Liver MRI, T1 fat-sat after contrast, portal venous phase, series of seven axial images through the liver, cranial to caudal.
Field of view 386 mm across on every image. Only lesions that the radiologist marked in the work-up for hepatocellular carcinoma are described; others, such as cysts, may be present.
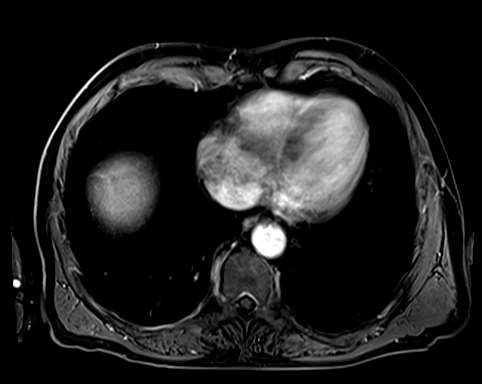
Image 1 of 7
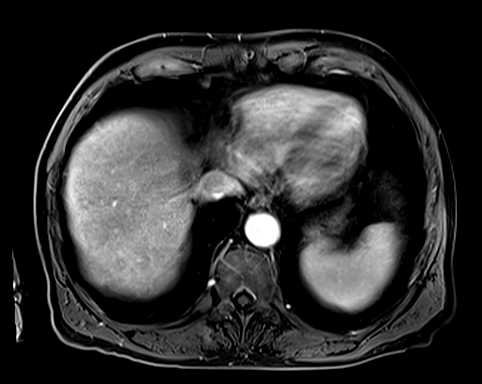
Image 2 of 7
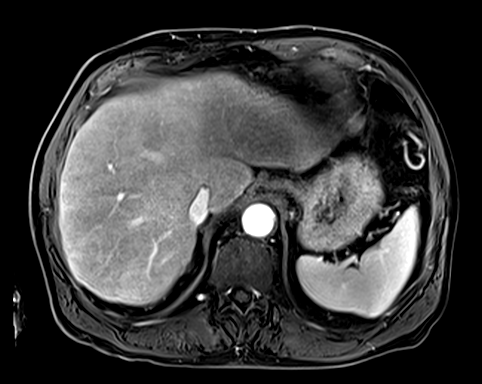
Image 3 of 7
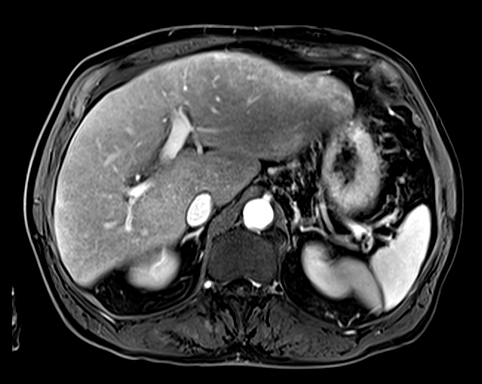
Image 4 of 7
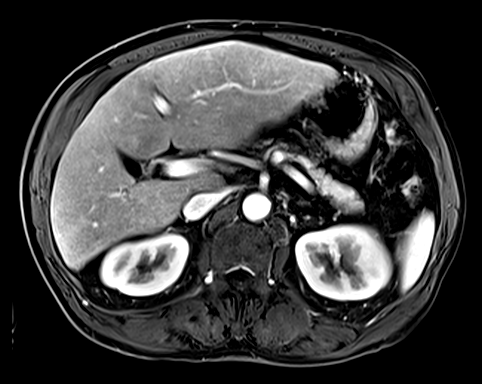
Image 5 of 7
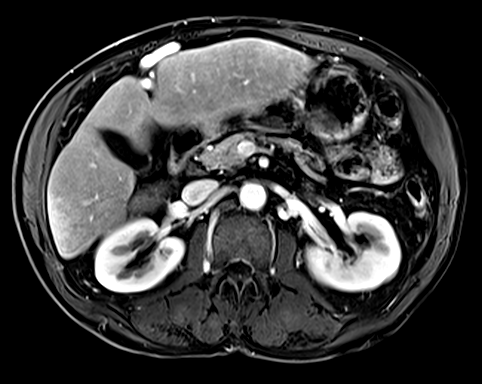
Image 6 of 7
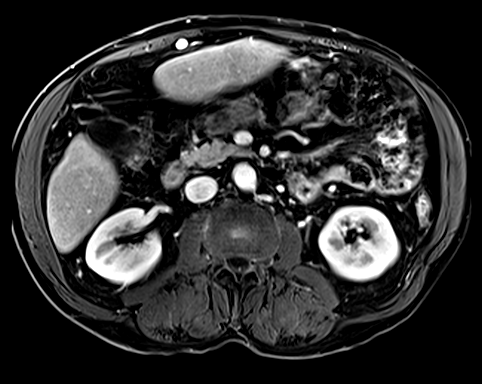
Image 7 of 7
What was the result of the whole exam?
This patient had no HCC. Background: cirrhosis.